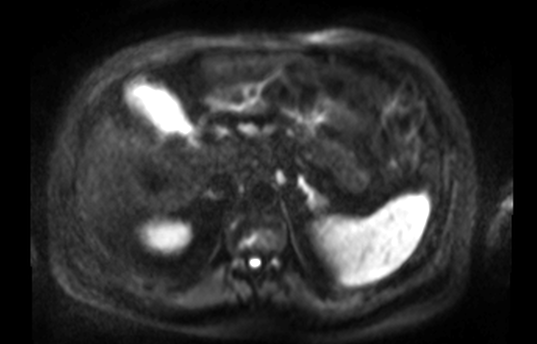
MRI abdomen, liver protocol, axial image.
Diffusion-weighted, high b-value, b600.
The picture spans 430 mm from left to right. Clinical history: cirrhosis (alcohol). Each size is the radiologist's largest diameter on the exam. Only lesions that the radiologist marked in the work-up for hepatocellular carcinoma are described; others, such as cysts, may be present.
{"findings": "A 34 mm segment 5 observation is seen. It is visible on high b-value diffusion.", "impression": "On the whole exam it was read as LI-RADS category LR-5 (definitely HCC). Tissue diagnosis: well differentiated HCC."}